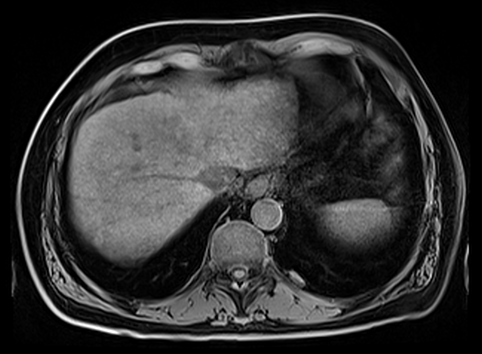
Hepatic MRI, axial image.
Pre-contrast T1 with fat suppression.
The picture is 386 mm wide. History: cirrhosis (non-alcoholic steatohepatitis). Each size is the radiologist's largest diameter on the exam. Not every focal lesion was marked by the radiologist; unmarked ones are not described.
Reading: There is a lesion of 12 mm in segment IV. It is hypointense on pre-contrast T1.
IMPRESSION: Reading of the full exam: LI-RADS LR-5. HCC by imaging criteria.